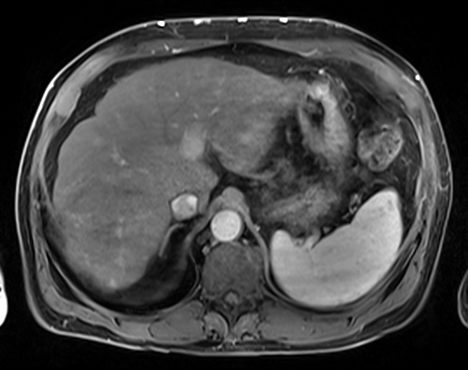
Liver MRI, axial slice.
Fat-suppressed T1, arterial phase.
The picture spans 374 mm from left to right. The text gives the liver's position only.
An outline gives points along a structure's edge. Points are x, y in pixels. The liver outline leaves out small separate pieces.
The outline of the liver runs through (177, 62) (221, 63) (234, 67) (256, 70) (284, 82) (299, 82) (299, 85) (290, 101) (275, 117) (272, 137) (258, 160) (249, 167) (234, 169) (227, 167) (217, 153) (210, 150) (205, 156) (205, 161) (218, 180) (209, 189) (201, 209) (199, 208) (201, 198) (197, 194) (190, 192) (181, 193) (168, 201) (167, 208) (169, 217) (167, 228) (147, 259) (142, 271) (123, 287) (102, 288) (95, 286) (75, 269) (65, 250) (63, 227) (56, 208) (56, 184) (60, 169) (63, 145) (71, 131) (78, 124) (93, 116) (102, 105) (104, 99) (121, 83) (142, 70) (163, 63).